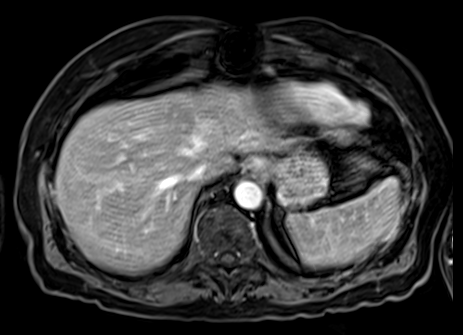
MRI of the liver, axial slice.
T1 fat-sat after contrast, delayed phase.
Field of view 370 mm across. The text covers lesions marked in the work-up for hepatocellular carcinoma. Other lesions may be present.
Lesion in segments 2 and 4. It is brighter than the liver in the delayed phase. An enhancing capsule in the delayed phase was recorded for this lesion. Washout in the delayed phase was recorded for this lesion but is not obvious on this image.
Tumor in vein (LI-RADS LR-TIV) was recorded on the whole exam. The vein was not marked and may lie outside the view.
Tissue diagnosis: well differentiated HCC.